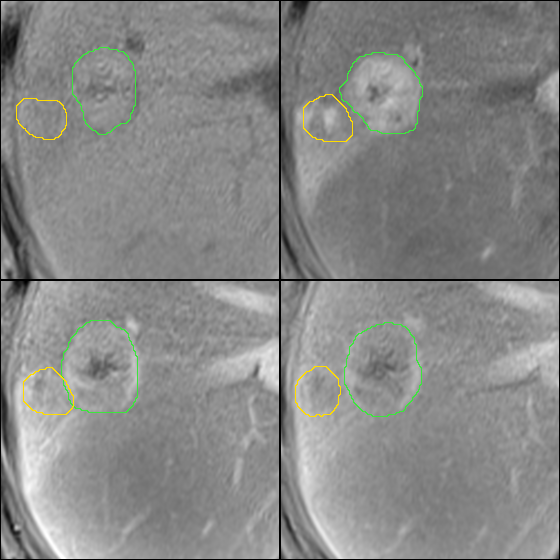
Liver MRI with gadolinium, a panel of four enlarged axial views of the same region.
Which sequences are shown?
Tiles from left to right. Upper row: pre-contrast T1; arterial phase. Lower row: portal venous phase; delayed phase.
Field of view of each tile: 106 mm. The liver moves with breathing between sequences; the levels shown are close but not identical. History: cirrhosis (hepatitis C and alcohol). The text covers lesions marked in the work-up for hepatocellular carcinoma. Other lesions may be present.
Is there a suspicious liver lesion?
A 37 mm observation in segment 8 is seen. It is about isointense to the liver on pre-contrast T1. It is hyperenhancing in the arterial phase. It is about isointense to the liver in the portal venous phase and has an enhancing capsule. It is darker than the liver in the delayed phase (washout).
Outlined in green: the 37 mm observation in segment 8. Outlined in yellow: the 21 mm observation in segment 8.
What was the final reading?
37 mm observation in segment 8. Major features: arterial phase hyperenhancement, washout and an enhancing capsule. LR-5, definitely HCC. Biopsy: moderately differentiated hepatocellular carcinoma. Another marked finding is a 21 mm observation in segment 8 (LR-5, HCC by imaging).